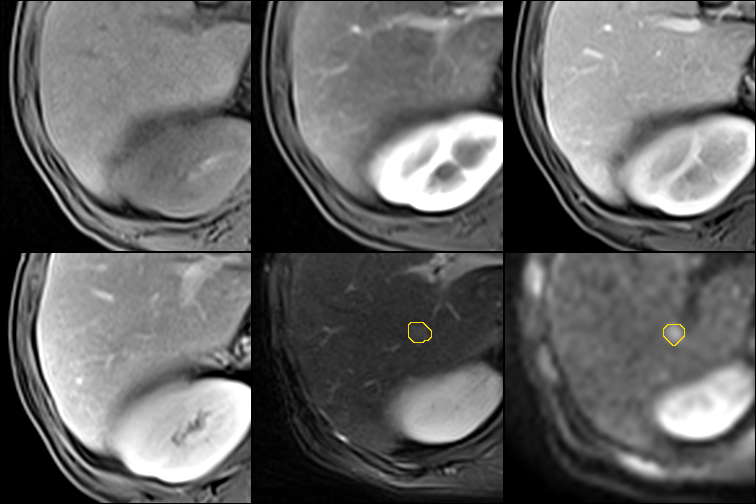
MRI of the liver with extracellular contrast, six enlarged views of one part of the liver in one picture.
Top row, left to right: pre-contrast T1; arterial phase; portal venous phase. Bottom row: delayed phase; fat-suppressed T2; high-b DWI.
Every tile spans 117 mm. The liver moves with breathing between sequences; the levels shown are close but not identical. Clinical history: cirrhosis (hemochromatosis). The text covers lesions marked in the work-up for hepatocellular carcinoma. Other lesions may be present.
A 10 mm observation in segment 6 is seen. It is brighter than the liver on T2. It is brighter than the liver on high b-value diffusion. It cannot be told from the liver on pre-contrast T1, in the arterial phase, in the portal venous phase or in the delayed phase.
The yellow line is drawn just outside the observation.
LI-RADS category LR-4 (probably HCC). The major features alone give LR-3; ancillary features allow a step up to LR-4. Recorded as a presumed dysplastic nodule; not diagnosed as HCC.